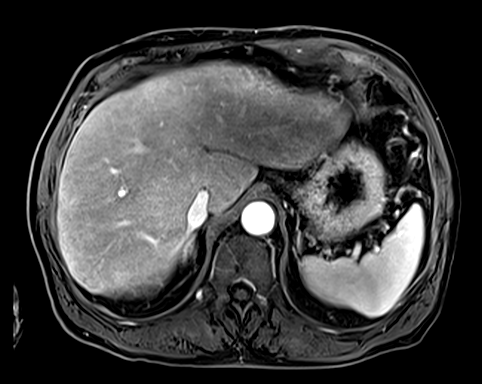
Hepatic MRI, axial slice.
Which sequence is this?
Portal venous phase T1 with fat suppression.
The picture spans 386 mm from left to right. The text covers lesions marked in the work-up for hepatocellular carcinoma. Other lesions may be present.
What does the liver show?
This patient had no HCC. Background: cirrhosis.